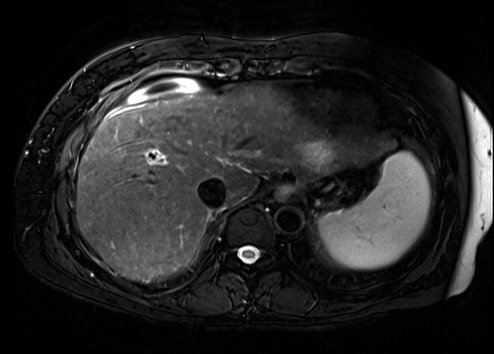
MRI of the liver, transverse image.
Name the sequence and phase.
T2 fat-sat.
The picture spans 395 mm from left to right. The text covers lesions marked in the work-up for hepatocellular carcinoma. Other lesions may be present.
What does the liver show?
There is a lesion of 37 mm in segment II. It is hyperintense on T2.
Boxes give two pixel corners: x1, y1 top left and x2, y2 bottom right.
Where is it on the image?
The lesion lies within x1=299 y1=141 x2=338 y2=173.
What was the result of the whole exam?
With all sequences, the radiologist's category is LR-5 (definitely HCC). Diagnosed as hepatocellular carcinoma on imaging.